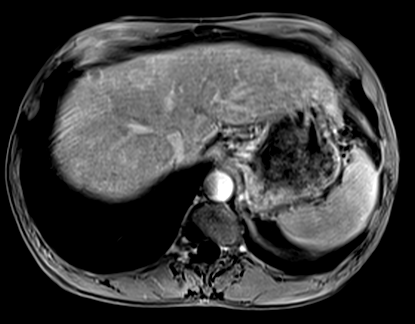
MRI of the liver, transverse image.
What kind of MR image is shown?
Fat-suppressed T1, delayed phase.
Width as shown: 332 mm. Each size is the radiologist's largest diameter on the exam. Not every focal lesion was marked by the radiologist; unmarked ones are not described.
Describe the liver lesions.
Lesion of 17 mm in segment 8. It shows washout in the delayed phase. An enhancing capsule in the delayed phase was recorded for this lesion.
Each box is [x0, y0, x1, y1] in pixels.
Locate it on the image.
The lesion lies within [87, 68, 102, 84].